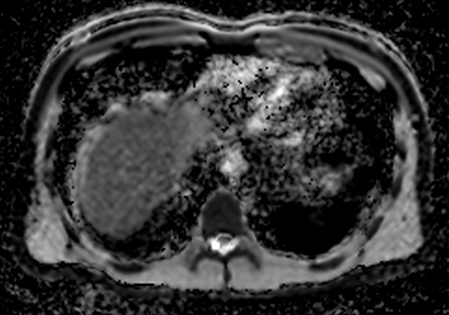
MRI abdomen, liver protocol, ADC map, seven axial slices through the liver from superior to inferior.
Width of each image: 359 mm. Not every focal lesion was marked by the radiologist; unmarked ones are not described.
Image 1
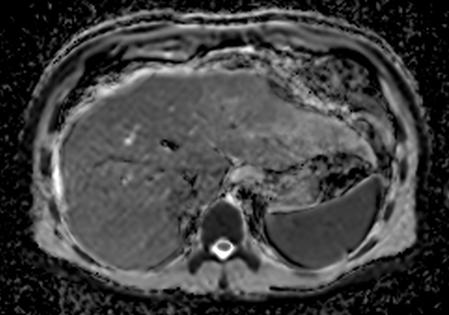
Image 2
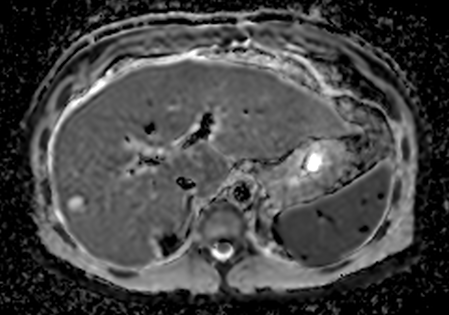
Image 3
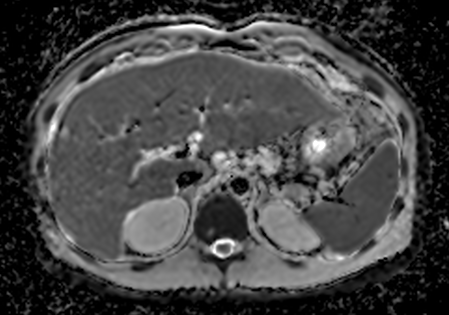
Image 4
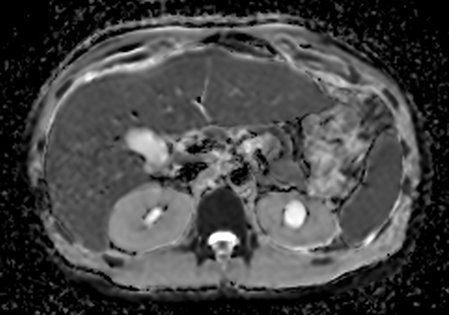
Image 5
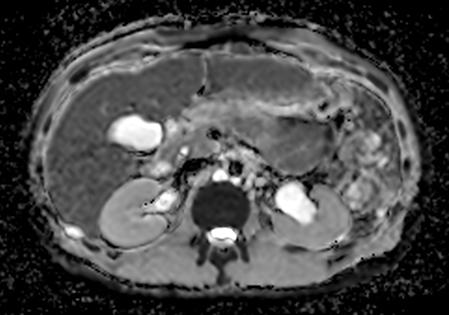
Image 6
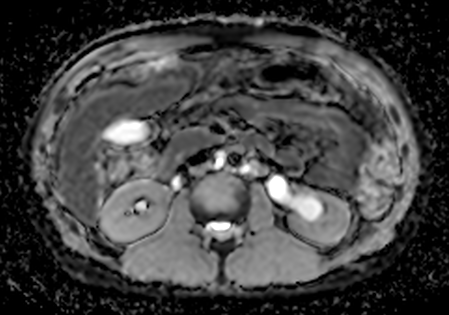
Image 7
- Impression: No hepatocellular carcinoma was diagnosed in this patient. Known cirrhosis.